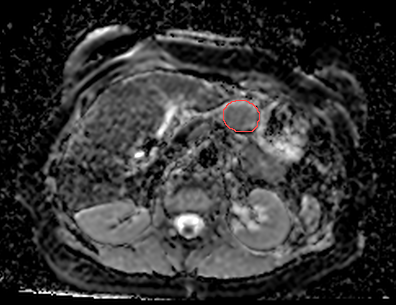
MRI of the liver, axial image.
ADC map.
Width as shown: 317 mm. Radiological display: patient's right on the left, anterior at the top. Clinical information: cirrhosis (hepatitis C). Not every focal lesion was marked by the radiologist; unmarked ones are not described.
{"findings": "This image shows a 32 mm lesion in the liver. It is visible on the ADC map.",
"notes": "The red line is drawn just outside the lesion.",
"impression": "On the whole exam it was read as LR-5 (definitely HCC). Tissue diagnosis: moderately differentiated HCC."}